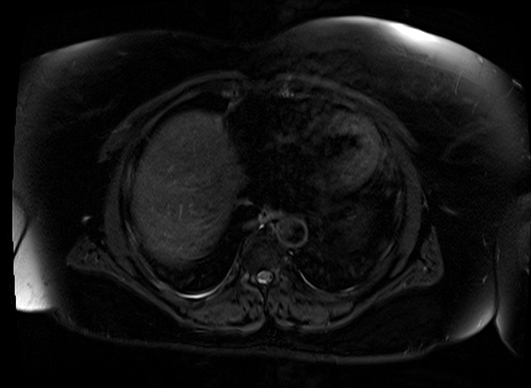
Hepatic MRI, T2 fat-sat, series of seven axial images through the liver, cranial to caudal.
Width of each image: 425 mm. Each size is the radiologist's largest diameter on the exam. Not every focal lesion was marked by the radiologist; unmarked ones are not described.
1.
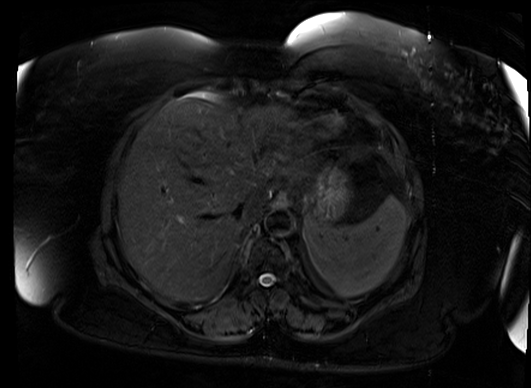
2.
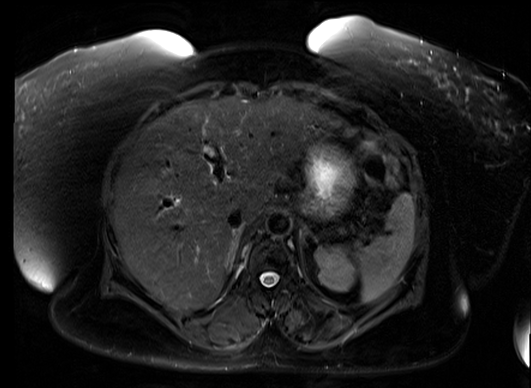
3.
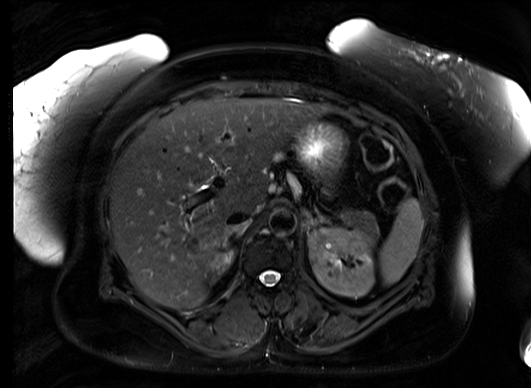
4. An observation of 3.0 cm in segment 7 is mildly hyperintense on T2.
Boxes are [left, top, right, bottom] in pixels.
Bounding box of the observation in segment 7: [189, 230, 218, 257].
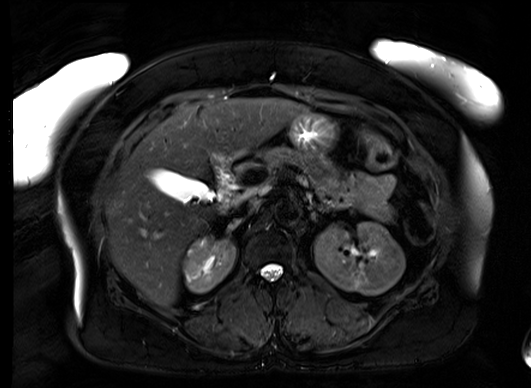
5.
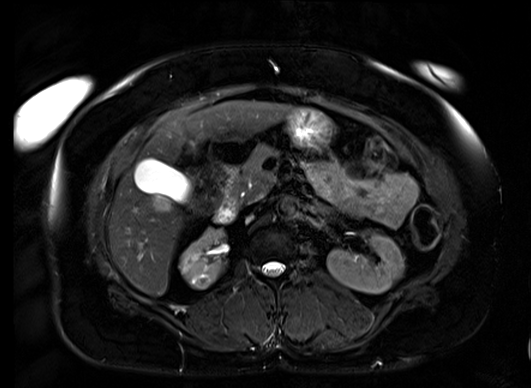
6. A 1.8 cm observation in segment 5 is mildly hyperintense on T2. Bounding box of the observation in segment 5: [153, 196, 171, 211].
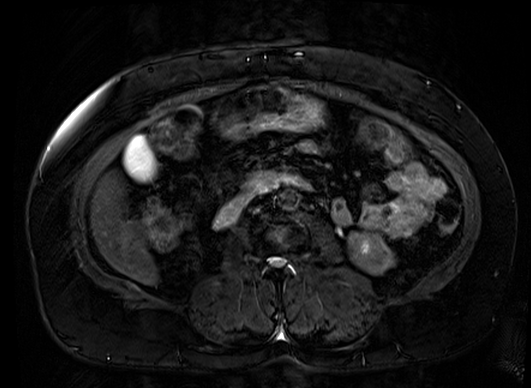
7.
Summary: Two lesions marked on this exam: 3.0 cm observation in segment 7, LR-5, biopsy-proven HCC; observation of 1.8 cm in segment 5, LR-5, HCC by imaging. Recorded pattern: multiple tumors; Barcelona criteria: early stage. Background: cirrhosis. The radiologist recorded no cirrhotic distortion.